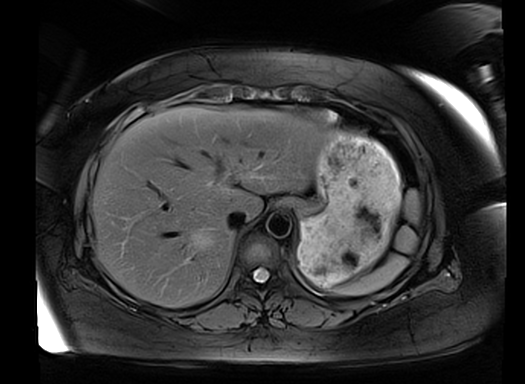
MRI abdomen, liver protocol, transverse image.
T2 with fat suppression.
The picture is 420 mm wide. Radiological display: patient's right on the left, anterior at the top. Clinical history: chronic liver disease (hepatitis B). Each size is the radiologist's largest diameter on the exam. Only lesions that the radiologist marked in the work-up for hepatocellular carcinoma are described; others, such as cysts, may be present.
Reading: There is a 21 mm segment 7 nodule. It is brighter than the liver on T2.
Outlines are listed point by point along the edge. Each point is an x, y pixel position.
The outline of the nodule runs through (196, 232) (205, 233) (210, 238) (211, 246) (209, 248) (204, 250) (196, 249) (191, 244) (191, 235).
IMPRESSION: With all sequences, the radiologist's category is LR-5 (definitely HCC). Tissue diagnosis: well differentiated HCC.